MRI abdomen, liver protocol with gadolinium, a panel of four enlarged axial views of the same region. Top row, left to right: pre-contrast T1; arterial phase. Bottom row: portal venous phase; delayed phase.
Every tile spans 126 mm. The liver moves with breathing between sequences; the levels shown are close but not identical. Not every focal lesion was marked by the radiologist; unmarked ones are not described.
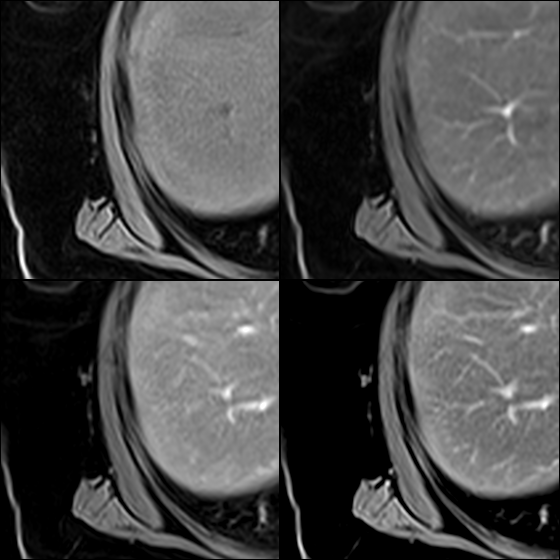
Conclusion: No hepatocellular carcinoma was diagnosed in this patient. No cirrhosis was recorded.